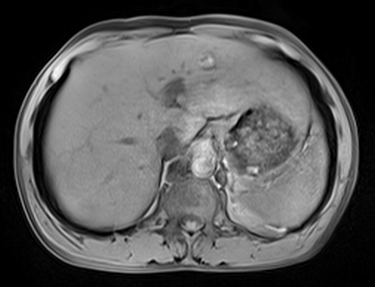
Liver MRI, transverse image.
Unenhanced T1 fat-sat.
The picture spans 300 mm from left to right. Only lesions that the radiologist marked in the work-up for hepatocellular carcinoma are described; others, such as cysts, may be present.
{"findings": "There is a lesion of 1.8 cm in segment 2. It is mildly hyperintense on pre-contrast T1."}